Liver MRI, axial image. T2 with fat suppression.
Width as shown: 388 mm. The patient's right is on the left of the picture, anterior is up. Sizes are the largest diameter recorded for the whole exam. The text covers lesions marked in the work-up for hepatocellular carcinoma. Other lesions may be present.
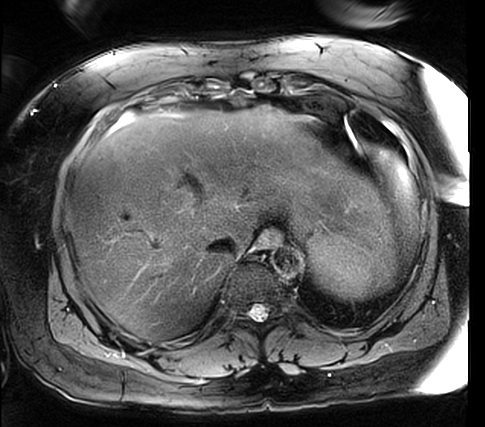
Summary: This patient had no HCC. Background: cirrhosis.